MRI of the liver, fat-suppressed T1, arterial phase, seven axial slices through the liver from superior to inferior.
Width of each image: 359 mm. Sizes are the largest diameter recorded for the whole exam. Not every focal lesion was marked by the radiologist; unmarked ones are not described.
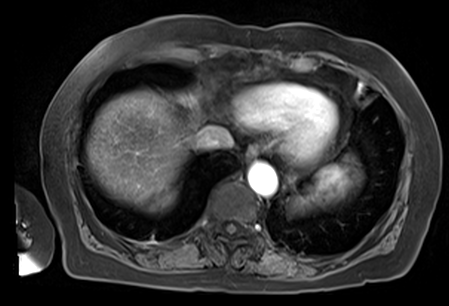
Image 1 of 7
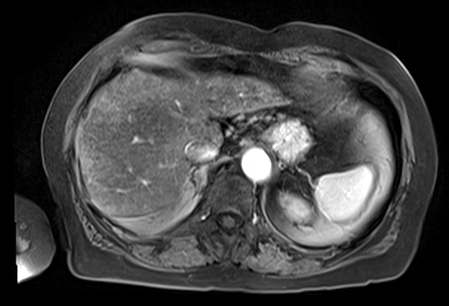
Image 2 of 7
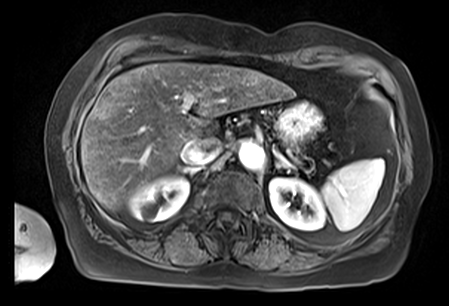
Image 3 of 7
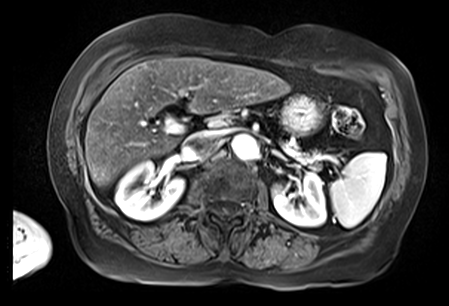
Image 4 of 7
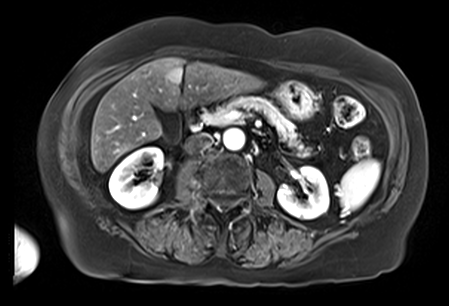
Image 5 of 7: A 14 mm segment 4 lesion shows arterial phase hyperenhancement.
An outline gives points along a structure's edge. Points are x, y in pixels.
The outline of the lesion runs through 175,68 181,69 181,77 178,83 173,82 169,77 169,72.
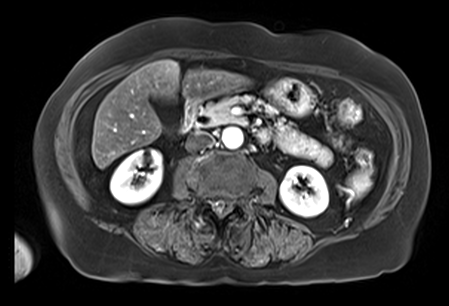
Image 6 of 7
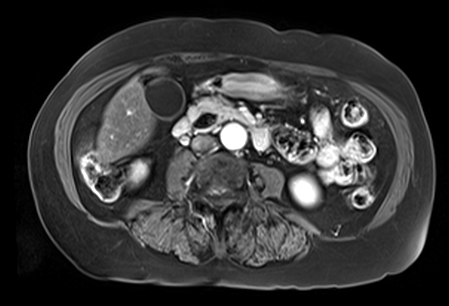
Image 7 of 7
One lesion marked on this exam: lesion of 14 mm in segment 4, LR-5, biopsy-proven HCC. Single tumor, very early stage by the Barcelona criteria. Chronic liver disease without cirrhosis. The radiologist recorded no cirrhotic distortion.